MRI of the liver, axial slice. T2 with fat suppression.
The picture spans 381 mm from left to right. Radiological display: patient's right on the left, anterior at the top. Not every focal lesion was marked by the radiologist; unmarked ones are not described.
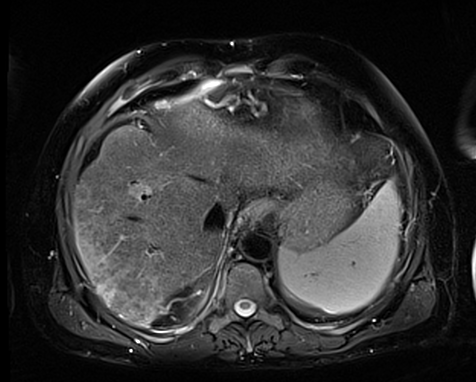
Lesion of 15 mm in segment 8. It has nearly the same signal as the liver on T2.